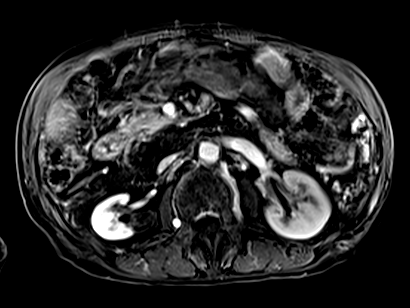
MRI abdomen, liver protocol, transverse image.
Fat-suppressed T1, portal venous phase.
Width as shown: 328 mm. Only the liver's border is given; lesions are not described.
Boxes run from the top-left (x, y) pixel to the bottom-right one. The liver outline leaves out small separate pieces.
Bounding box of the liver: (48, 101) to (73, 140).